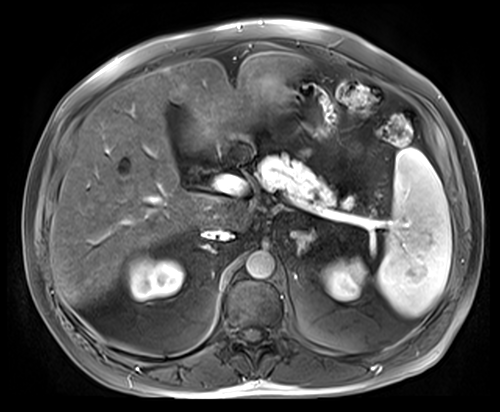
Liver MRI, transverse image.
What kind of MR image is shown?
Fat-suppressed T1, arterial phase.
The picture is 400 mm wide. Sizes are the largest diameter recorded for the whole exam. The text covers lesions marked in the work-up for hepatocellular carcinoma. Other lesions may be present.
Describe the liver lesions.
This image shows a lesion of 42 mm in segment 3. It enhances more than the liver in the arterial phase. It is cut away from its widest part here.
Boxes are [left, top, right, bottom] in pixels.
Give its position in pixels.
The lesion lies within [257, 76, 287, 101].
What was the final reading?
Reading of the full exam: LR-5, definitely HCC. Diagnosed as hepatocellular carcinoma on imaging.